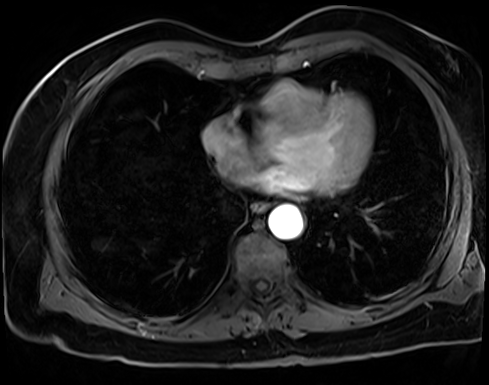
MRI of the liver, fat-suppressed T1, arterial phase, seven axial slices through the liver from superior to inferior.
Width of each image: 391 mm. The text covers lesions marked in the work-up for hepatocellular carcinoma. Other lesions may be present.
Image 1
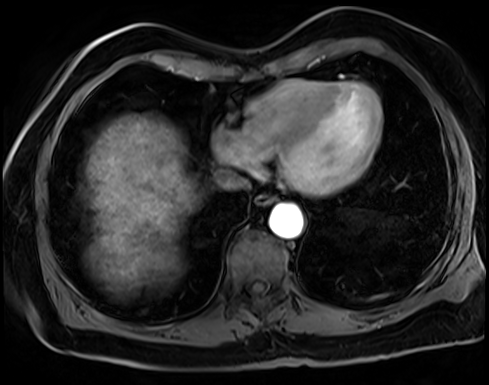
Image 2
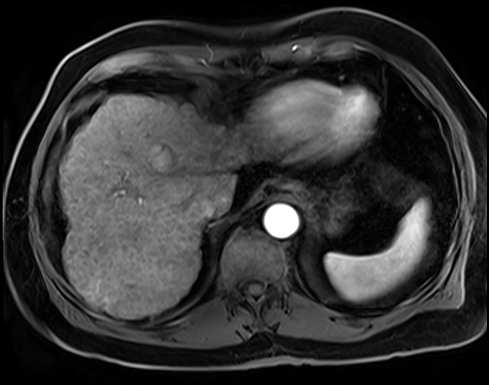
Image 3: An observation of 3.1 cm in segment 4 is hyperintense in the arterial phase.
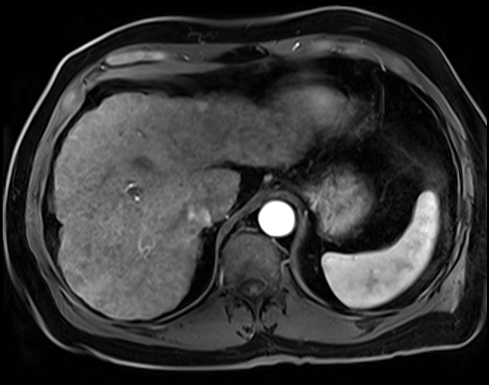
Image 4: The 31 mm observation in segment 4 is seen again. A 1.0 cm segment 2 observation shows arterial phase hyperenhancement.
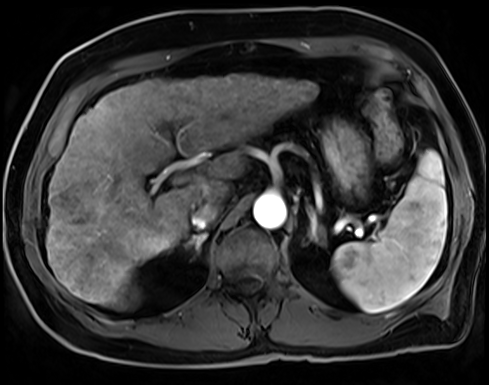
Image 5
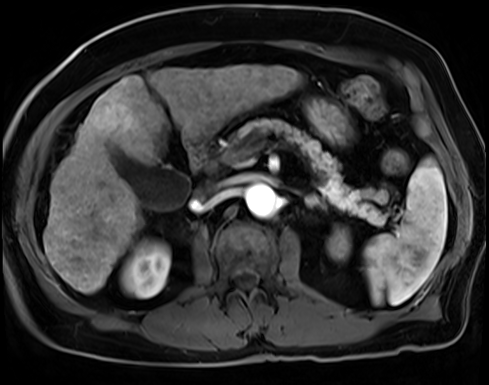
Image 6: A 4.5 cm observation in segment 4 shows arterial phase hyperenhancement.
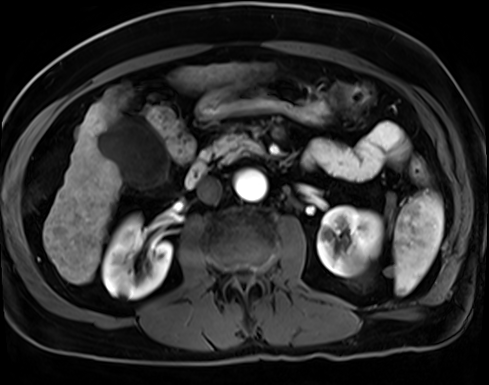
Image 7
Summary: Three lesions marked on this exam: 3.1 cm observation in segment 4, LR-5, HCC by imaging; observation of 1.0 cm in segment 2, LR-3, presumed dysplastic nodule; 4.5 cm segment 4 observation, LR-5, HCC by imaging. Multiple tumors, beyond early stage by the Barcelona criteria. Background: cirrhosis. The radiologist recorded moderate cirrhotic distortion, a nodular contour and varices as a sign of portal hypertension.